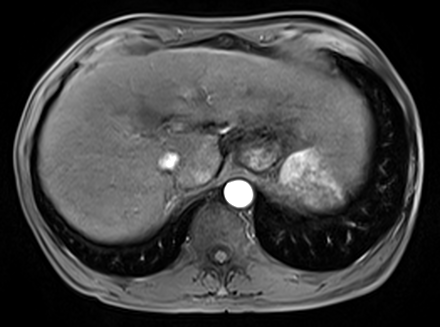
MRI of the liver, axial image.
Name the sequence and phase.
Arterial phase T1 with fat suppression.
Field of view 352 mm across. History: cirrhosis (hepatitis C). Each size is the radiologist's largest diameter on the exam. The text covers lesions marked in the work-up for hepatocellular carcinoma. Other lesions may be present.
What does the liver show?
17 mm lesion in segment I. It enhances more than the liver in the arterial phase.
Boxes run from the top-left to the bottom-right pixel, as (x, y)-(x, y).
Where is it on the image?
The lesion lies within (195, 171)-(209, 183).
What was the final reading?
Reading of the full exam: LR-5, definitely HCC. HCC by imaging criteria.